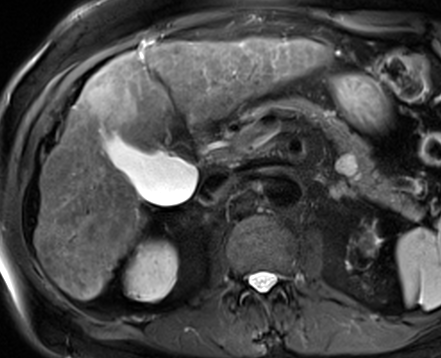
Liver MRI with an extracellular gadolinium agent, one level of the liver on six sequences.
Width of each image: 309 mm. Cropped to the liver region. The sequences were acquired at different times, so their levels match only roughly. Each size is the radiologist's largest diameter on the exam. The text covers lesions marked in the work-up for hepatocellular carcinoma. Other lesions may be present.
Image 1 of 6: T2 with fat suppression.
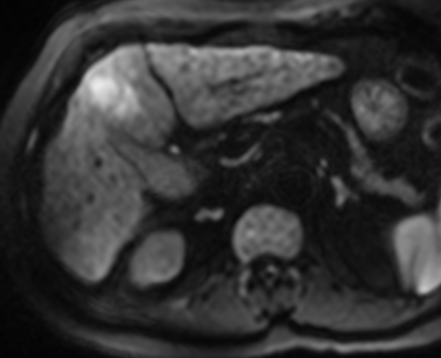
Image 2 of 6: Diffusion-weighted, high b-value (b = 800 s/mm²). A 45 mm lesion in segment 4 is brighter than the liver on high b-value diffusion.
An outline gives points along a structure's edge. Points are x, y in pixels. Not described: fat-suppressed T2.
The outline of the lesion runs through 102,74 119,78 131,88 131,92 138,104 136,112 124,117 112,117 95,103 95,98 90,90 90,79 93,76 100,76.
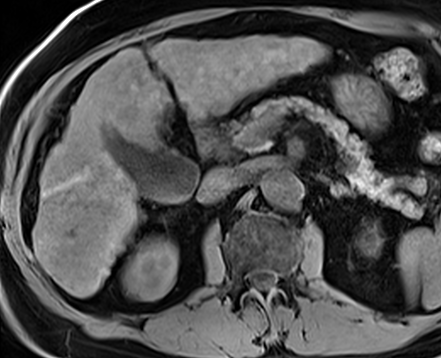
Image 3 of 6: Pre-contrast T1 with fat suppression. The lesion is not visible on pre-contrast T1.
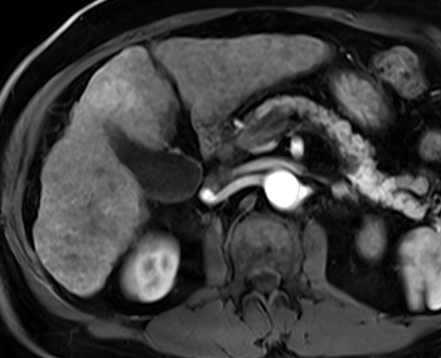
Image 4 of 6: Arterial phase T1 with fat suppression. The lesion shows arterial phase hyperenhancement. Outline of the lesion: 102,76 112,76 135,88 137,100 130,110 104,109 95,106 89,100 88,92 90,85 97,78.
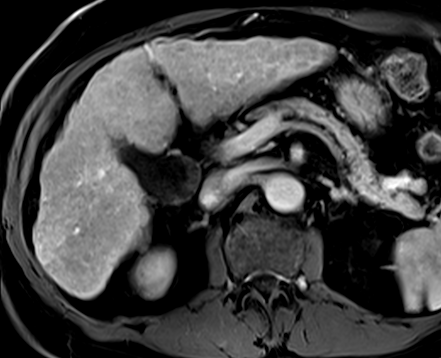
Image 5 of 6: Fat-suppressed T1, portal venous phase. The lesion has nearly the same signal as the liver in the portal venous phase and shows no capsule. Outline of the lesion: 103,75 111,75 117,79 126,80 144,91 145,115 142,118 129,117 101,108 92,88 96,80.
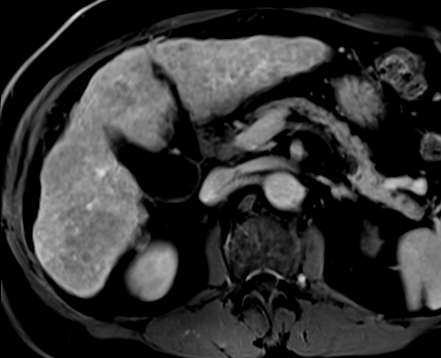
Image 6 of 6: Fat-suppressed T1, delayed phase. The lesion shows subtle washout in the delayed phase. The outline of the lesion runs through 99,77 113,77 115,79 123,77 127,79 132,83 139,96 139,101 121,115 104,113 99,108 94,93 94,82.
Summary: Lesion of 45 mm in segment 4. LI-RADS LR-5. HCC by imaging criteria.